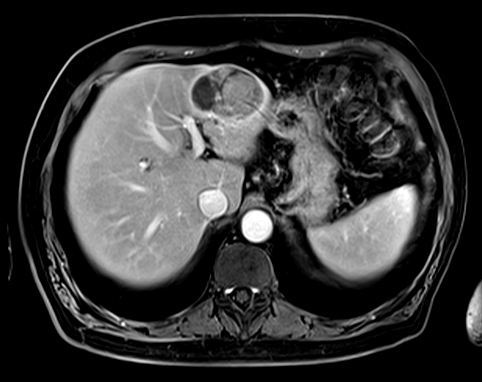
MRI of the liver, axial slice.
T1 fat-sat after contrast, portal venous phase.
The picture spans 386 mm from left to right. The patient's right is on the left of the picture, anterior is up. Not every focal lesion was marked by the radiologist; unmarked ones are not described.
Reading: This image shows a lesion of 62 mm in segments II and III. It shows washout in the portal venous phase. An enhancing capsule in the portal venous phase was recorded for this lesion.
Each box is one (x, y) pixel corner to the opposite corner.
Bounding box of the lesion: (193, 64) to (268, 120).